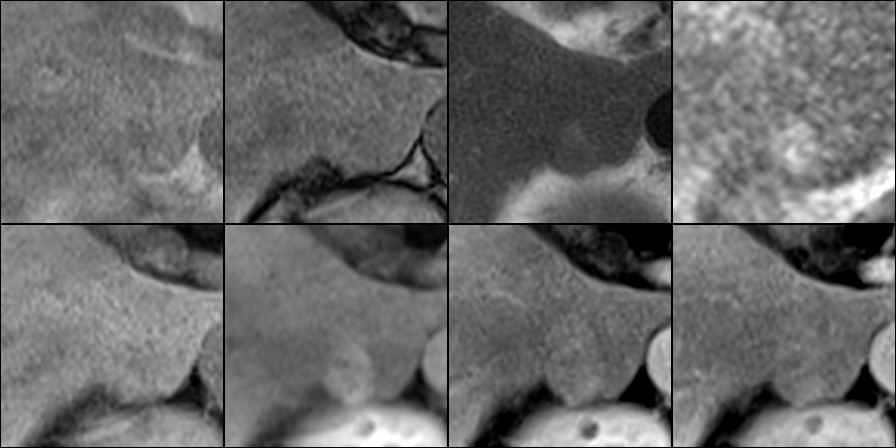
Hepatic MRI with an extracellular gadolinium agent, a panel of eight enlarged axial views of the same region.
Tiles from left to right. Upper row: in-phase T1; opposed-phase T1; T2 with incomplete fat suppression; high-b DWI. Lower row: pre-contrast T1; arterial phase; portal venous phase; delayed phase.
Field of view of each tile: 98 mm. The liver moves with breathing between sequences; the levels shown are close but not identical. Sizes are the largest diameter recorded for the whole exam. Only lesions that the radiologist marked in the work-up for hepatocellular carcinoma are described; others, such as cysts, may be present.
Description: A 32 mm mass in segment 6 is seen. It is slightly brighter than the liver on T2. It is hyperintense on high b-value diffusion. It is hyperenhancing in the arterial phase. It shows no washout in the portal venous phase and has a non-enhancing capsule. It has nearly the same signal as the liver in the delayed phase. It is not visible on pre-contrast T1. The radiologist also recorded an enhancing capsule in the delayed phase. Washout in the delayed phase was recorded for this lesion and is subtle at most on these views.
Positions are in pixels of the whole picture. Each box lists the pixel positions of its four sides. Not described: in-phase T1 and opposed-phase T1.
On the high-b DWI tile, the mass lies within left=778, top=122, right=817, bottom=168.
Impression: 32 mm mass in segment 6. Major features: arterial phase hyperenhancement, washout and an enhancing capsule. LR-5 (definitely HCC). HCC by imaging criteria.